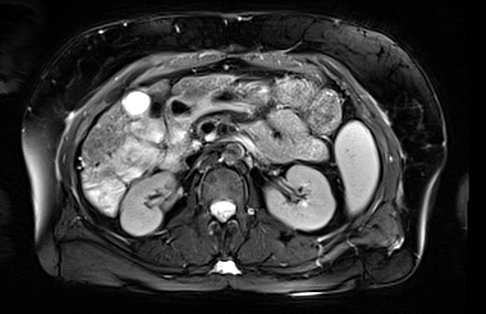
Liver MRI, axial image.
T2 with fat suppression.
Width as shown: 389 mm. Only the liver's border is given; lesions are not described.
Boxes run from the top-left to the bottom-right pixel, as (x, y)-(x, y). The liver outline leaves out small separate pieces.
Bounding box of the liver: (82, 104)-(122, 163). A separate part of the liver in this plane: (172, 74)-(236, 95). A separate part of the liver in this plane: (146, 81)-(166, 92).